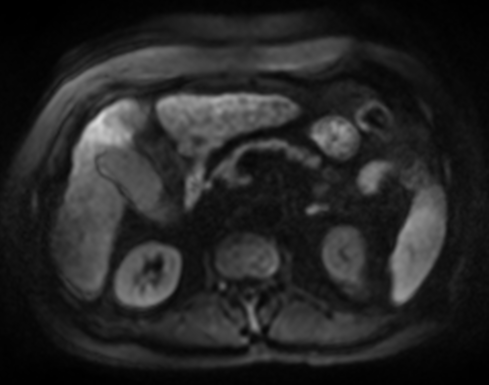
MRI of the liver, axial slice.
Diffusion-weighted, high b-value, b800.
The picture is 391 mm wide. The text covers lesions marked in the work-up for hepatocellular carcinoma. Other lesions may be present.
Reading: Observation of 4.5 cm in segment 4. It is hyperintense on high b-value diffusion.
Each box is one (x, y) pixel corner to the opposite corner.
Position of the observation: (87, 119) to (131, 144).